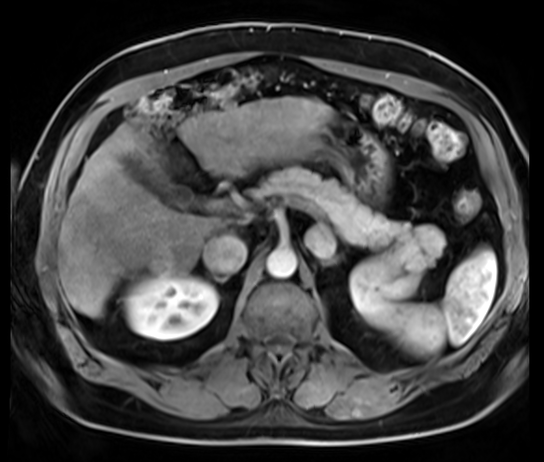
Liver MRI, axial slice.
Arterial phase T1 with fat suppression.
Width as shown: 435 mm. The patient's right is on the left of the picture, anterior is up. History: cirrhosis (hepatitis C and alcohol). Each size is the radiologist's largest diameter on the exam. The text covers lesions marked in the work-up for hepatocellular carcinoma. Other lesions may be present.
Description: There is a lesion of 32 mm in segment 6. It enhances more than the liver in the arterial phase. This slice passes off its center.
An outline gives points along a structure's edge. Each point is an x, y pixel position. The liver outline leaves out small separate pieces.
The outline of the lesion runs through 164,251 169,252 172,256 171,271 158,271 155,269 154,262 157,256.
IMPRESSION: Reading of the full exam: LR-5 (definitely HCC). Diagnosed as hepatocellular carcinoma on imaging.
The liver's border passes through 128,127 138,129 143,133 146,148 144,147 133,152 120,154 121,165 132,180 141,189 152,196 155,201 170,214 177,217 197,218 205,221 212,221 217,225 218,229 204,235 196,260 189,269 177,272 140,269 125,273 111,284 102,298 98,310 95,314 91,315 83,312 72,302 66,290 60,264 62,238 73,203 90,165 104,145 121,130. Another part of it: 296,100 310,100 331,111 330,116 316,128 306,144 298,148 265,153 222,167 211,168 206,165 194,151 180,131 186,126 222,115 230,115 245,110 252,105.